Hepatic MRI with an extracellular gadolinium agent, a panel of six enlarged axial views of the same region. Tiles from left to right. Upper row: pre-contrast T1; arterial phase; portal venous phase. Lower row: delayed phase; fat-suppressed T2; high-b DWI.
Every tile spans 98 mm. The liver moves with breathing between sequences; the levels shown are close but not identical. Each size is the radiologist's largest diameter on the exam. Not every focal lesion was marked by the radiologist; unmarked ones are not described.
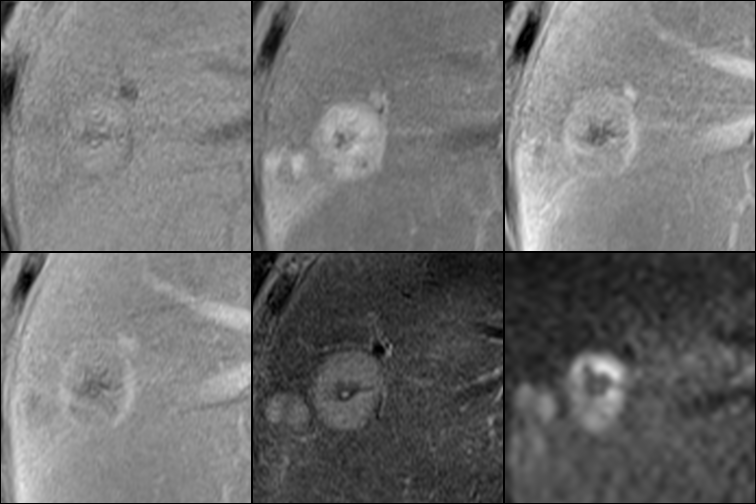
Description: There is a 37 mm lesion in segment VIII. It is about isointense to the liver on pre-contrast T1. It enhances more than the liver in the arterial phase. It has nearly the same signal as the liver in the portal venous phase and is bordered by an enhancing capsule. It shows washout in the delayed phase. It is hyperintense on T2.
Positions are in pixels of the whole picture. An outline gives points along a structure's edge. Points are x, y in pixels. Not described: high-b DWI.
Outline of the 37 mm lesion in segment VIII on the pre-contrast T1 tile: 95,97 117,102 126,118 126,150 121,164 99,177 94,177 83,168 79,151 70,140 72,111 79,104.
Conclusion: 37 mm lesion in segment VIII. Major LI-RADS features recorded: arterial phase hyperenhancement, washout and an enhancing capsule. LI-RADS LR-5. Biopsy: moderately differentiated hepatocellular carcinoma. Also in view: a 21 mm lesion in segment VIII (LR-5, HCC by imaging).